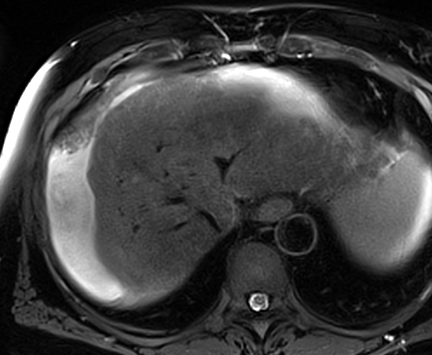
Liver MRI with gadolinium, nine axial images at one level of the liver.
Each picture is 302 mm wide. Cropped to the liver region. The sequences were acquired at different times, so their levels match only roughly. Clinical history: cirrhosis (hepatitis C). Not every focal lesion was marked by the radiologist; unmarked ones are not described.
(1/9) T2 fat-sat.
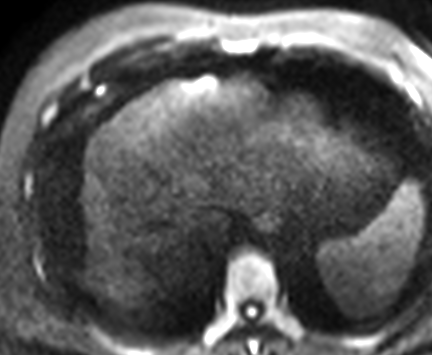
(2/9) DWI at high b-value (b = 800 s/mm²).
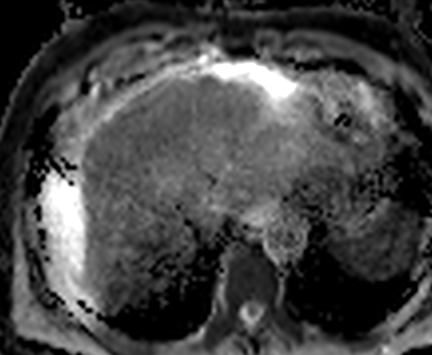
(3/9) ADC map.
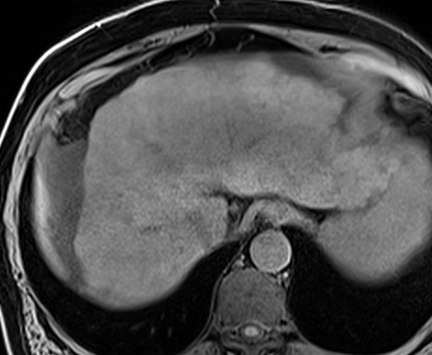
(4/9) Pre-contrast T1 with fat suppression.
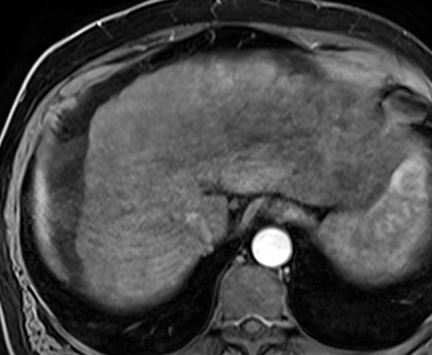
(5/9) Arterial phase, first of three in one breath-hold.
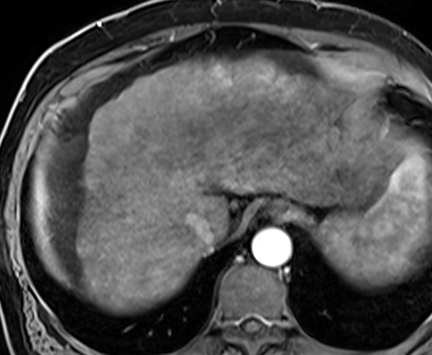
(6/9) Second of three arterial acquisitions.
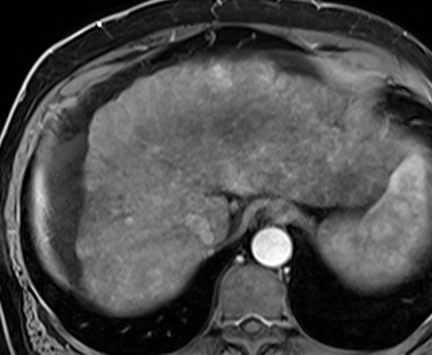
(7/9) Arterial phase, third of three in one breath-hold.
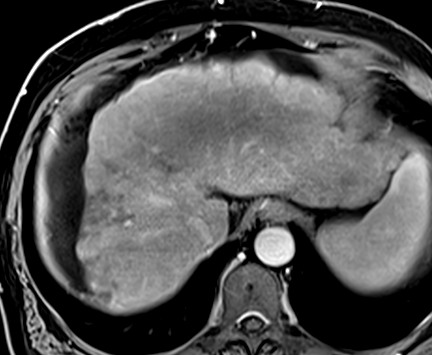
(8/9) T1 fat-sat after contrast, portal venous phase.
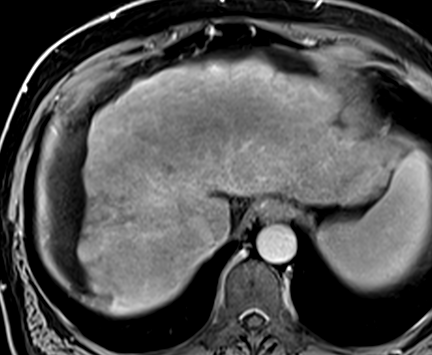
(9/9) Delayed phase T1 with fat suppression.
- Impression: This patient had no HCC.